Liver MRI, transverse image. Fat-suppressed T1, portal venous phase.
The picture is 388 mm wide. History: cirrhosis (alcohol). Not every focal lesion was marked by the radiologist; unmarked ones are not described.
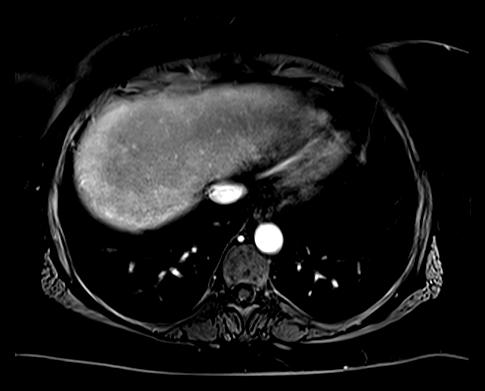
No HCC was found on this exam.